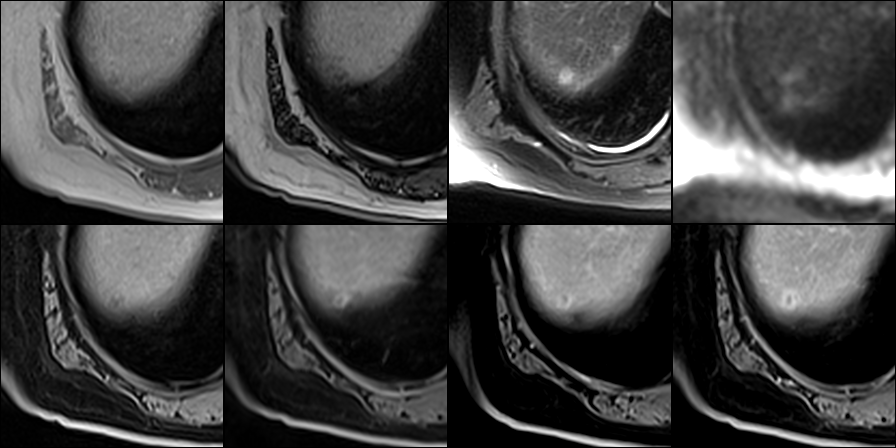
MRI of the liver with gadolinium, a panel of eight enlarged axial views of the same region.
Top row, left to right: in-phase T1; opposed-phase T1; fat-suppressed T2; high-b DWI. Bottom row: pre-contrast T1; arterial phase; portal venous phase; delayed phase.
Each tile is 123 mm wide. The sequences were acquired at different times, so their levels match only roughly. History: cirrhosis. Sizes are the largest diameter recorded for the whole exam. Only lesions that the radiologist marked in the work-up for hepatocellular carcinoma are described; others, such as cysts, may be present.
Findings: A 1.2 cm lesion in segment 7 is seen. It has high signal on T2. It is hypointense on pre-contrast T1. It is darker than the liver in the arterial phase. It has nearly the same signal as the liver in the portal venous phase and has an enhancing capsule. It shows no washout in the delayed phase. It is not visible on high b-value diffusion. Arterial phase hyperenhancement was recorded for this lesion but is not obvious on these views.
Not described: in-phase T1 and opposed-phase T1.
Summary: Lesion of 1.2 cm in segment 7. Major LI-RADS features recorded: arterial phase hyperenhancement and an enhancing capsule. LR-4 (probably HCC). The radiologist's working diagnosis was a dysplastic nodule.